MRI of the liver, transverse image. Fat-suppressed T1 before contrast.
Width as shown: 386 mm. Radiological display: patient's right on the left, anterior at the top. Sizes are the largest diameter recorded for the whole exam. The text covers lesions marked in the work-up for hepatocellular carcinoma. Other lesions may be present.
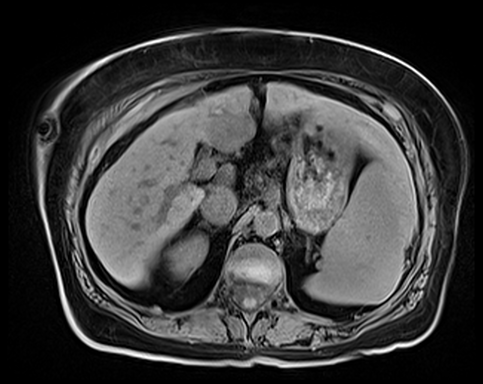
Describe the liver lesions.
This image shows a 44 mm mass in segment IV. It has low signal on pre-contrast T1.
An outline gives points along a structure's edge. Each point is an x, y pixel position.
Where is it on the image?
The outline of the mass runs through (225, 116) (247, 116) (252, 120) (251, 135) (244, 143) (233, 150) (218, 149) (212, 144) (212, 141) (209, 137) (209, 128) (212, 123) (219, 117).
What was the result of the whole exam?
With all sequences, the radiologist's category is LI-RADS LR-5. HCC by imaging criteria.